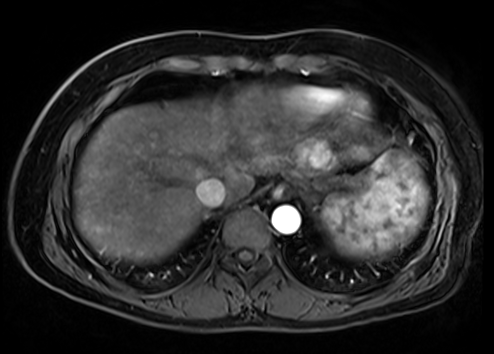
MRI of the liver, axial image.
T1 fat-sat after contrast, arterial phase.
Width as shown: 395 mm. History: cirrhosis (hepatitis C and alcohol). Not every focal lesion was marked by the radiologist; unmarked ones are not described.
Reading: This image shows a 3.7 cm mass in segment II. It shows arterial phase hyperenhancement.
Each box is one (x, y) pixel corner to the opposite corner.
Bounding box of the mass: (296, 140) to (333, 169).
IMPRESSION: On the whole exam it was read as LI-RADS LR-5. HCC by imaging criteria.